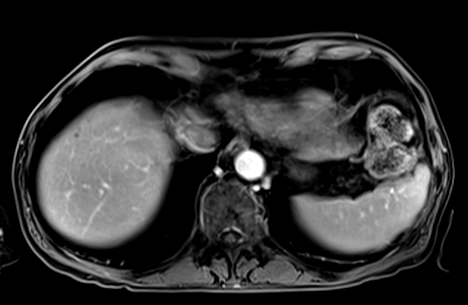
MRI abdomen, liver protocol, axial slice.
Fat-suppressed T1, delayed phase.
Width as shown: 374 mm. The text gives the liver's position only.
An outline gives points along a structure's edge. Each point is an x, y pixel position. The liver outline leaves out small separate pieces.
The liver's border passes through 118,99 144,99 150,104 159,117 175,151 172,157 168,178 166,180 165,191 153,218 144,230 134,238 127,239 124,242 78,242 56,221 47,218 41,211 41,206 38,202 38,172 40,169 40,163 43,155 57,135 71,124 91,115 105,104.